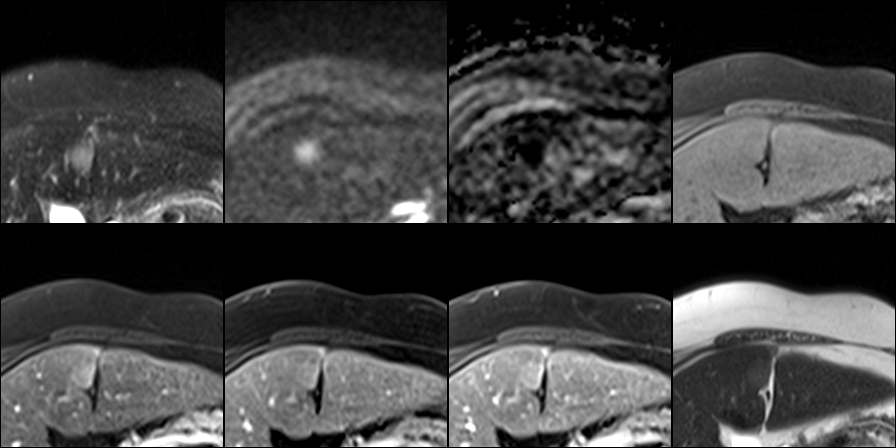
Liver MRI with extracellular contrast, a panel of eight enlarged axial views of the same region.
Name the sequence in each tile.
Tiles from left to right. Upper row: fat-suppressed T2; high-b DWI; ADC map; pre-contrast T1. Lower row: arterial phase; portal venous phase; delayed phase; T2 HASTE.
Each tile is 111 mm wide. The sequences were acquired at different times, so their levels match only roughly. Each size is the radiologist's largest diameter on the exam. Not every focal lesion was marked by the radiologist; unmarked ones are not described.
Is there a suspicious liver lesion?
This image shows a 14 mm segment 4 lesion. It is hyperintense on T2. It is much brighter than the liver on high b-value diffusion. It is visible on the ADC map. It is about isointense to the liver on pre-contrast T1. It enhances more than the liver in the arterial phase. It is brighter than the liver in the portal venous phase. It is brighter than the liver in the delayed phase. The radiologist also recorded an enhancing capsule. Washout was recorded for this lesion but is not obvious on these views.
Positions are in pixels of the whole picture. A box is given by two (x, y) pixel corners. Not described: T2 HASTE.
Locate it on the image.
Position of the lesion on the pre-contrast T1 tile: (750, 145)-(761, 161).
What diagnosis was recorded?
14 mm lesion in segment 4. Major LI-RADS features recorded: arterial phase hyperenhancement, washout and an enhancing capsule. LR-5 (definitely HCC). Biopsy showed well differentiated hepatocellular carcinoma.